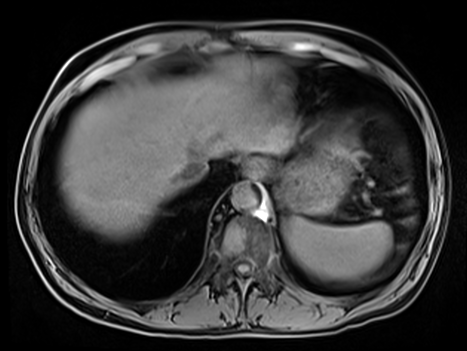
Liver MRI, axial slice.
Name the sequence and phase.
Pre-contrast T1 with fat suppression.
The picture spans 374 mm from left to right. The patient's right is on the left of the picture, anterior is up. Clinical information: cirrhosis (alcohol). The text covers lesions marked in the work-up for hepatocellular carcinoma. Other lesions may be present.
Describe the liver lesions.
No HCC was found on this exam.